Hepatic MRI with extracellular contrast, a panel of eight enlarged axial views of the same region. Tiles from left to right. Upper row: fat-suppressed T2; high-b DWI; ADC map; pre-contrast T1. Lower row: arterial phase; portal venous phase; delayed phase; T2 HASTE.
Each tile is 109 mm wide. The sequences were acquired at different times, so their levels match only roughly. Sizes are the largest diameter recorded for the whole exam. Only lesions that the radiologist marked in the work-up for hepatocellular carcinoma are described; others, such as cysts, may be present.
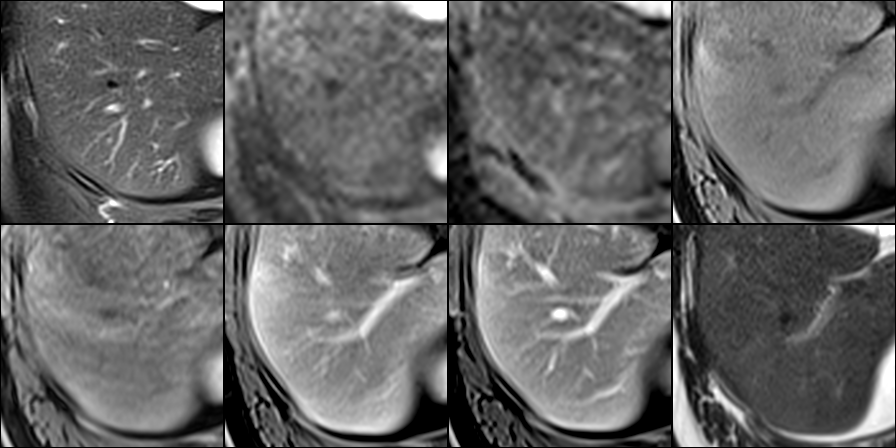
Impression: No HCC was found on this exam. No cirrhosis was recorded.